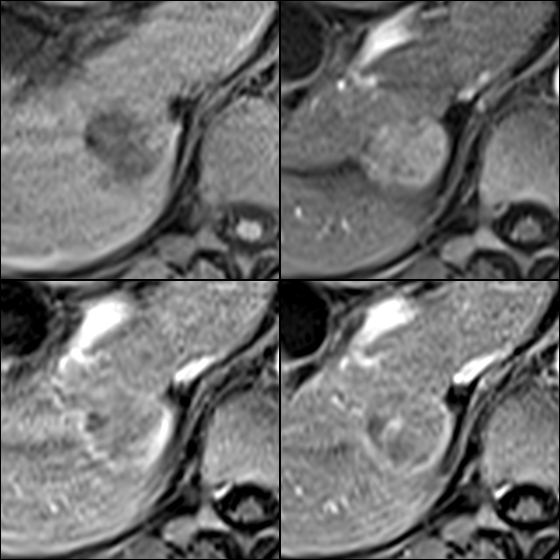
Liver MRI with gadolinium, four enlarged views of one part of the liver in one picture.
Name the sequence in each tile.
Top row, left to right: pre-contrast T1; arterial phase. Bottom row: portal venous phase; delayed phase.
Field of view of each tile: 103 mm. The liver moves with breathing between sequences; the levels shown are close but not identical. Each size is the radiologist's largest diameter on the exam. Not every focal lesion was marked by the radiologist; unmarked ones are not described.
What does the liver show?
There is a 35 mm lesion in segment VII. It is hypointense on pre-contrast T1. It is hyperenhancing in the arterial phase. It washes out in the portal venous phase and is bordered by an enhancing capsule. It washes out in the delayed phase.
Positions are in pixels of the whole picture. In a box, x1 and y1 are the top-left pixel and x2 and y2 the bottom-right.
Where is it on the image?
On the arterial phase tile, the lesion lies within x1=360 y1=113 x2=450 y2=186.
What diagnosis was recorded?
35 mm segment VII lesion. Major features: arterial phase hyperenhancement, washout and an enhancing capsule. Also recorded: fat in the lesion. LR-5 (definitely HCC). Tissue diagnosis: well differentiated HCC.